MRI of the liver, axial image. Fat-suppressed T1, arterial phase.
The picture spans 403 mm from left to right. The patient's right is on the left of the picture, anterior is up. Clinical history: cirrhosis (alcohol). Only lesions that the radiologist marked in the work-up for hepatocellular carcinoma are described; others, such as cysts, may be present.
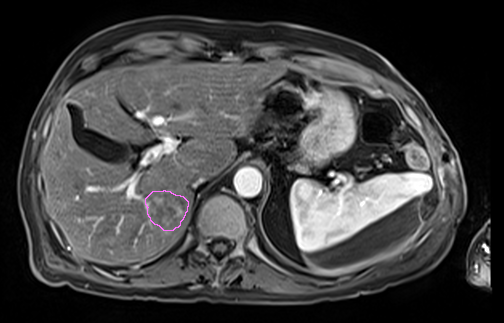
35 mm lesion in segment VII. It shows arterial phase hyperenhancement.
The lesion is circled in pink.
On the whole exam it was read as LR-5 (definitely HCC). Biopsy showed well differentiated hepatocellular carcinoma.